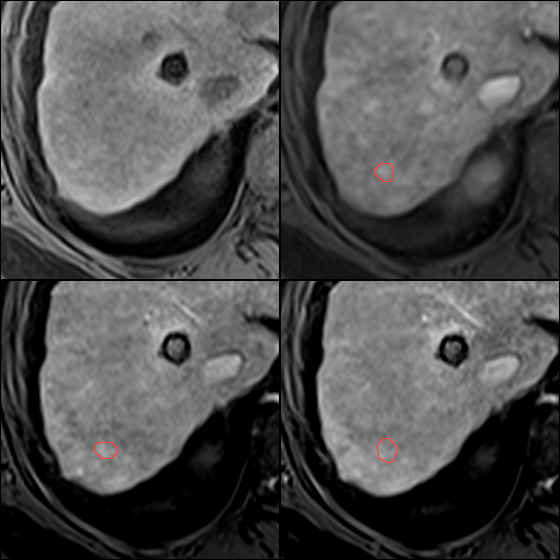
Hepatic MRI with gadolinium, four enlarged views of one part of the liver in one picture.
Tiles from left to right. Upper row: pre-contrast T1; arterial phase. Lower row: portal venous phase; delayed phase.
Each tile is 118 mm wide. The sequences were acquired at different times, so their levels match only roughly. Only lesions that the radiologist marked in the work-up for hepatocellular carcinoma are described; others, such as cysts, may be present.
There is a 1.1 cm segment 8 nodule. It enhances more than the liver in the arterial phase. It stays brighter than the liver in the portal venous phase (no washout) and has no enhancing capsule. It shows no washout in the delayed phase. It is not visible on pre-contrast T1. It is small, is seen only after contrast and enhances in the arterial phase without washout, which fits nodule-like arterial phase hyperenhancement (NAPH). It is cut away from its widest part on these views.
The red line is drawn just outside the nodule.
LR-3 (intermediate probability of malignancy). Recorded as a presumed dysplastic nodule; not diagnosed as HCC.